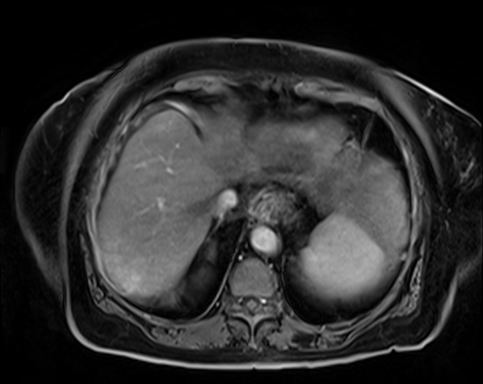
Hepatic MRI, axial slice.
Arterial phase T1 with fat suppression.
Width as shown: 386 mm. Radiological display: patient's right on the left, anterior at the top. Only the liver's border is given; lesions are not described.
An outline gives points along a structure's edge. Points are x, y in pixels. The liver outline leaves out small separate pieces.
The outline of the liver runs through 167,110 173,110 188,121 195,132 196,138 201,143 206,140 206,133 195,116 199,113 209,113 242,123 241,137 258,158 259,180 228,179 210,194 192,204 186,210 185,218 201,219 206,215 209,222 205,232 187,259 183,269 169,283 152,288 137,287 121,283 109,273 107,261 102,249 101,209 104,197 114,180 119,164 131,140 147,122. A separate part of the liver in this plane: 349,152 357,152 362,159 390,174 401,188 403,196 403,228 399,251 391,263 388,263 386,254 382,248 360,222 345,210 337,207 330,207 321,203 307,190 313,180 331,162 334,160 336,163.